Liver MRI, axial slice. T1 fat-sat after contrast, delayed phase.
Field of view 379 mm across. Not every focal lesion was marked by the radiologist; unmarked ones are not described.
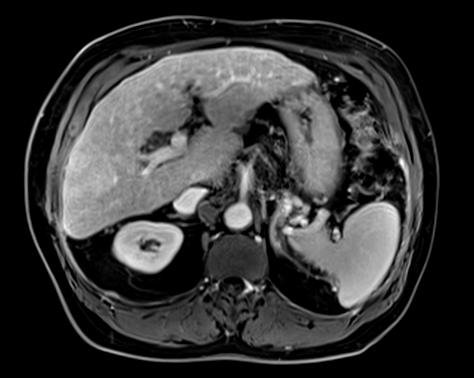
FINDINGS: There is a 63 mm lesion in segments 5, 6, 7 and 8. It remains hyperintense to the liver in the delayed phase without washout and has no enhancing capsule. This slice passes off its center.
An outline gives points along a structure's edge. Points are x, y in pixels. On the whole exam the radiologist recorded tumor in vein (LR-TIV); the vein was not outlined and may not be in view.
The outline of the lesion runs through 75,150 83,150 86,153 104,154 107,159 113,171 113,178 111,180 111,187 99,196 89,193 70,198 65,195.
Summary: Biopsy showed hepatocellular carcinoma.